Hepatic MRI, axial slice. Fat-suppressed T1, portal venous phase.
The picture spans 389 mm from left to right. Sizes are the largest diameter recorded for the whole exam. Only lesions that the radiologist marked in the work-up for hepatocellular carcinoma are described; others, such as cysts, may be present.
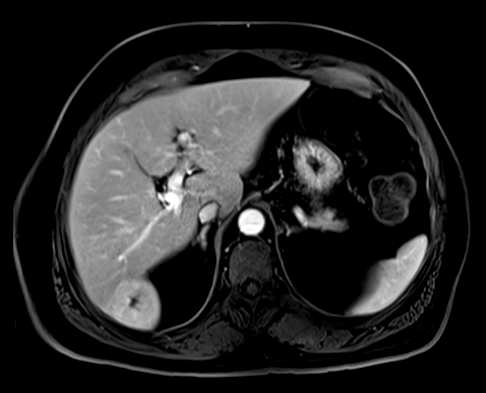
5.0 cm observation in segments 6 and 7. It remains hyperintense to the liver in the portal venous phase without washout. The radiologist also recorded an enhancing capsule in the portal venous phase.
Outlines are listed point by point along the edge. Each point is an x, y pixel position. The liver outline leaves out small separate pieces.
On the whole exam it was read as LI-RADS category LR-5 (definitely HCC). HCC by imaging criteria.
The liver's border passes through 240,80 297,80 306,81 307,83 298,94 279,107 261,125 260,131 255,140 254,151 248,168 245,171 239,171 236,174 239,193 238,201 233,210 224,217 221,217 222,203 216,199 209,199 198,207 195,213 193,230 187,242 178,250 170,253 157,263 144,269 143,274 157,295 157,315 156,322 153,327 136,327 115,319 102,309 87,289 72,248 72,193 74,191 75,178 80,166 80,160 87,144 103,122 120,111 126,110 144,99 150,98 159,93 169,92 171,90 194,89 196,87 211,86 213,84.